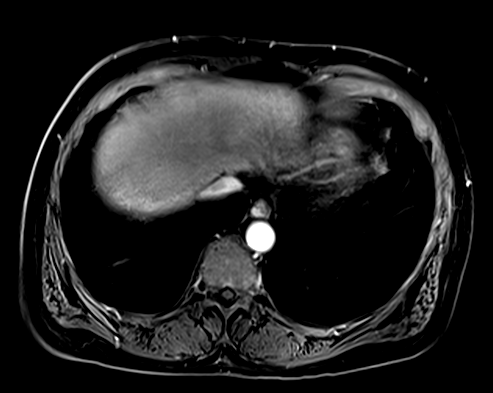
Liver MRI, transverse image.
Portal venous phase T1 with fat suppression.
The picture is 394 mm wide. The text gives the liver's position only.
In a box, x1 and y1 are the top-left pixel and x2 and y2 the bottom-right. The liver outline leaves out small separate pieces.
The liver lies within x1=94 y1=82 x2=306 y2=215.